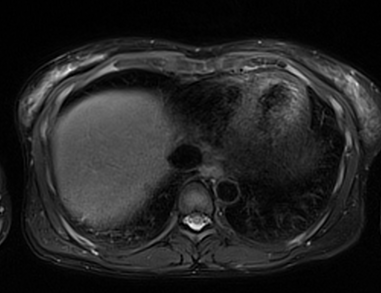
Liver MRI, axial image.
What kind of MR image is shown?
Fat-suppressed T2.
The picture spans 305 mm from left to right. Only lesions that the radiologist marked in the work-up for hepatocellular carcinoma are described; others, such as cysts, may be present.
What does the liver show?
No HCC was found on this exam. Background: cirrhosis.